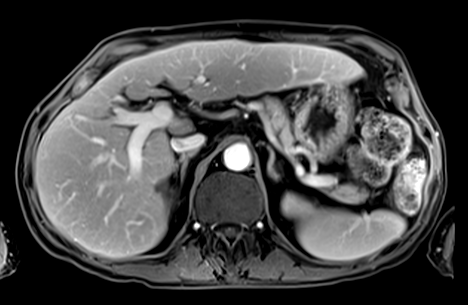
Liver MRI, transverse image.
Delayed phase T1 with fat suppression.
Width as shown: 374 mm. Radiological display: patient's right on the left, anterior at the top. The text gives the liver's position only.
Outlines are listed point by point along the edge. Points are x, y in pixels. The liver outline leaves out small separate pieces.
Liver outline: 214,38 231,38 257,43 261,41 324,43 340,49 342,53 361,67 361,71 343,80 305,82 280,91 271,91 266,94 239,98 233,101 200,101 166,82 165,85 168,91 166,98 154,98 144,102 145,105 160,102 169,107 169,119 165,124 165,131 169,141 177,150 174,175 166,187 168,231 165,239 154,251 138,260 120,260 109,255 80,251 54,231 38,202 34,187 34,154 50,120 105,68 121,57 144,50 170,46 182,41 212,40.